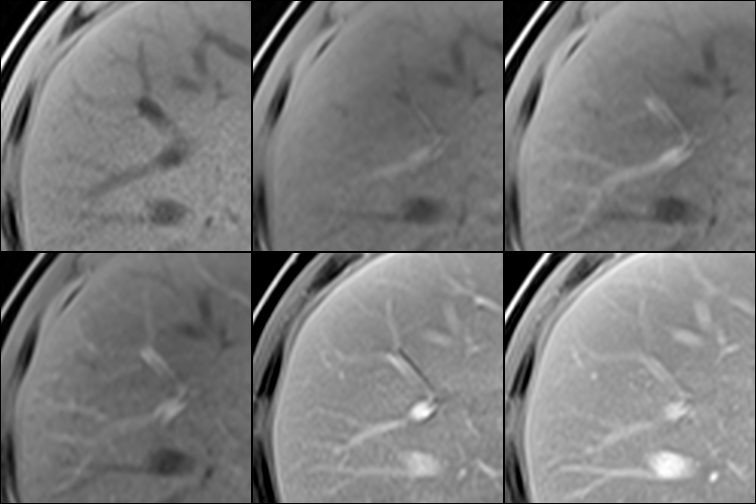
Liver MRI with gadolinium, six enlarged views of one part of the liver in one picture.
Tiles from left to right. Upper row: pre-contrast T1; first of three arterial acquisitions; second of three arterial acquisitions. Lower row: arterial phase, third of three in one breath-hold; portal venous phase; delayed phase.
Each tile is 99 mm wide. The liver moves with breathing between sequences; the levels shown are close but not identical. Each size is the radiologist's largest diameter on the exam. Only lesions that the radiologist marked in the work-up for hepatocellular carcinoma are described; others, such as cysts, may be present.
Impression: No HCC was found on this exam. Chronic liver disease without cirrhosis.